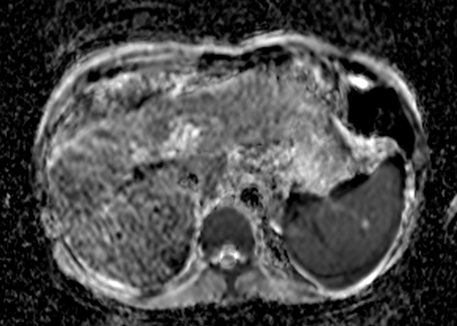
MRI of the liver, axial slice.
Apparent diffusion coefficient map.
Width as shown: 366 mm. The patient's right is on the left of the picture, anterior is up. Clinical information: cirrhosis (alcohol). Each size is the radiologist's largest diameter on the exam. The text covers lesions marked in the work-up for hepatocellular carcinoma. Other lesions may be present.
IMPRESSION: No HCC was found on this exam.